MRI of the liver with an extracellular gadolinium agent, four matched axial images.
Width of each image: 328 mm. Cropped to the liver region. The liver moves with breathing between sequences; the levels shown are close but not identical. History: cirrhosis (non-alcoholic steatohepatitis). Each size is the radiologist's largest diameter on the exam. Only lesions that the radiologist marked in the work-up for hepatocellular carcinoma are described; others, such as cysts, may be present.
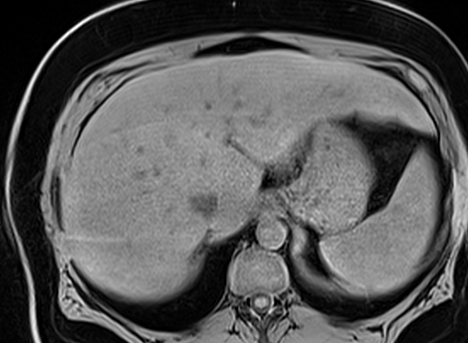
1. Pre-contrast T1 with fat suppression.
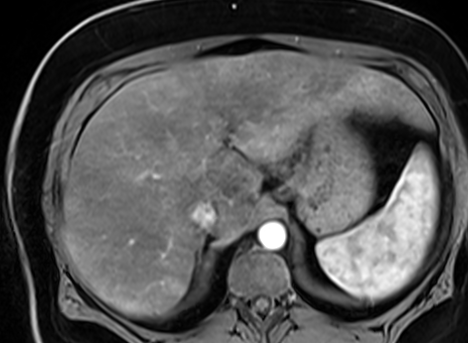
2. Fat-suppressed T1, arterial phase.
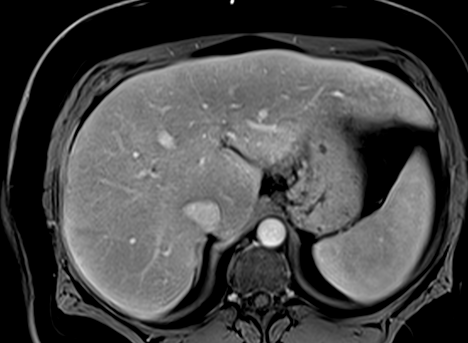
3. Portal venous phase T1 with fat suppression.
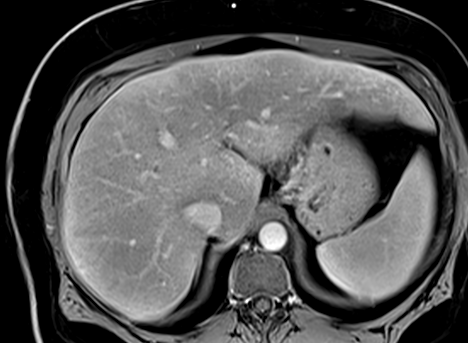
4. Delayed phase T1 with fat suppression.
IMPRESSION: This patient had no HCC.